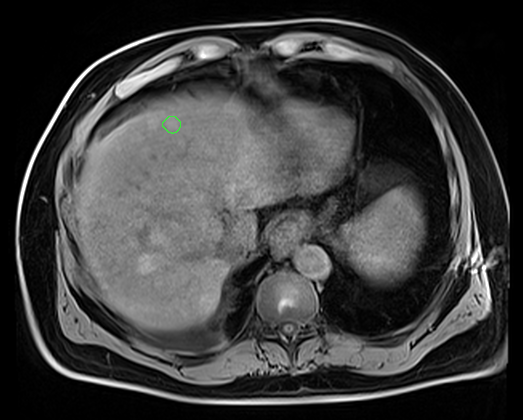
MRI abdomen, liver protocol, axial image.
Pre-contrast T1 with fat suppression.
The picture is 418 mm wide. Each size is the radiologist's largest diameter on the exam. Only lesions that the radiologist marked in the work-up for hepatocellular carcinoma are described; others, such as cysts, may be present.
Description: This image shows a segment 2 nodule. It is visible on pre-contrast T1. This slice passes off its center.
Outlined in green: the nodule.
Summary: On the whole exam it was read as LI-RADS LR-4. Recorded as a presumed dysplastic nodule; not diagnosed as HCC.